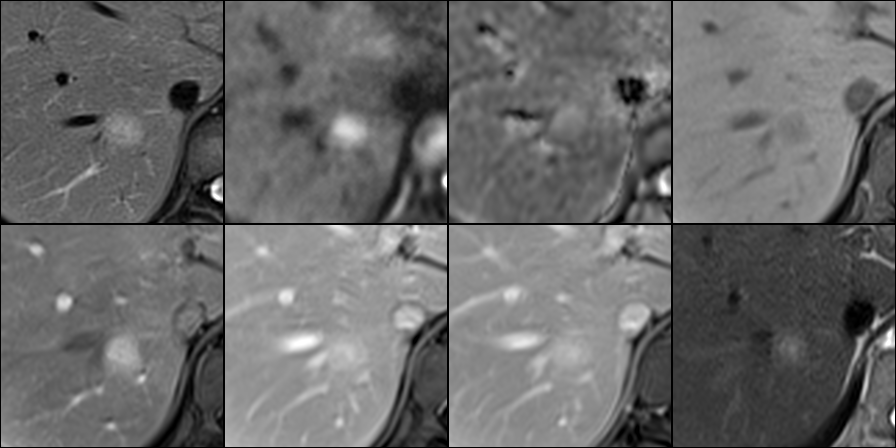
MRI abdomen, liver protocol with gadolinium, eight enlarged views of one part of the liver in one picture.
Tiles from left to right. Upper row: fat-suppressed T2; high-b DWI; ADC map; pre-contrast T1. Lower row: arterial phase; portal venous phase; delayed phase; T2 HASTE.
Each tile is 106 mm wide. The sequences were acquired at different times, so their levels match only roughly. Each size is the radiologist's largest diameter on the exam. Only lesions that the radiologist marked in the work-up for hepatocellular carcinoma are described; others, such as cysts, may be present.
- Findings: This image shows a lesion of 2.1 cm in segment VII. It has high signal on T2. It is brighter than the liver on high b-value diffusion. It can be seen on the ADC map. It has low signal on pre-contrast T1. It shows arterial phase hyperenhancement. It is brighter than the liver in the portal venous phase and shows no capsule. It is brighter than the liver in the delayed phase. Washout was recorded for this lesion but is not obvious on these views.
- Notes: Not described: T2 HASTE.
- Impression: 2.1 cm segment VII lesion. Major features: arterial phase hyperenhancement and washout. LI-RADS category LR-5 (definitely HCC). Tissue diagnosis: well differentiated HCC.